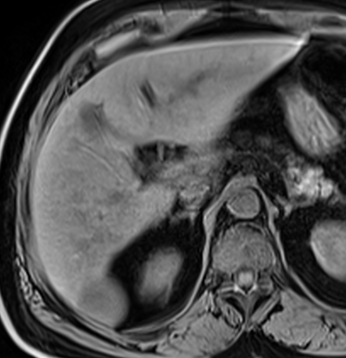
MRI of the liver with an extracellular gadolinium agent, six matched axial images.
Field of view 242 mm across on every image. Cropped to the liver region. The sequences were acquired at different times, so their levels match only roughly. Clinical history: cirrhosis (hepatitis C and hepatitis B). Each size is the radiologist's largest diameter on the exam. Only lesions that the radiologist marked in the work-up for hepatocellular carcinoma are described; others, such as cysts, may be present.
(1/6) Unenhanced T1 fat-sat. A 5.0 cm mass in segments 6 and 7 is darker than the liver on pre-contrast T1.
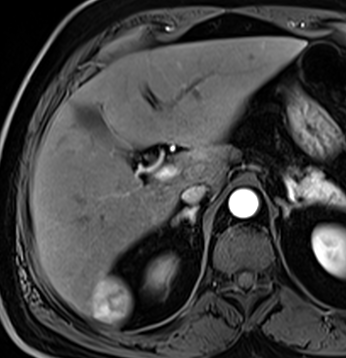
(2/6) T1 fat-sat after contrast, arterial phase. The mass is hyperenhancing in the arterial phase.
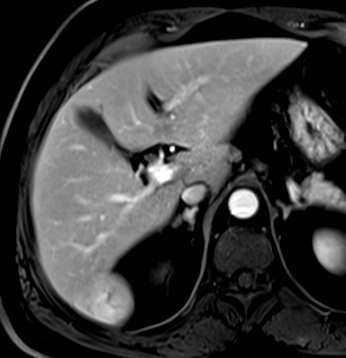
(3/6) Portal venous phase T1 with fat suppression. The mass remains hyperintense to the liver in the portal venous phase without washout.
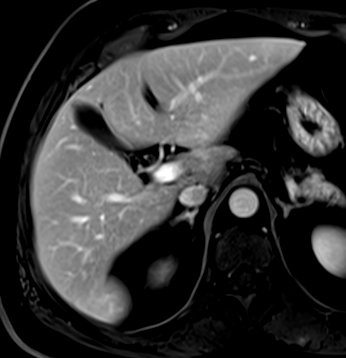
(4/6) Fat-suppressed T1, delayed phase. The mass has nearly the same signal as the liver in the delayed phase.
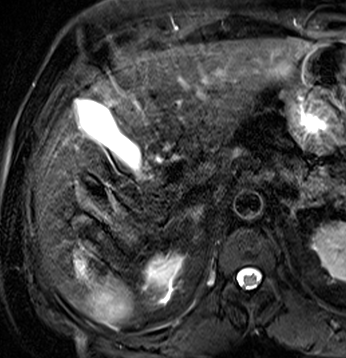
(5/6) T2 fat-sat. The mass is hyperintense on T2.
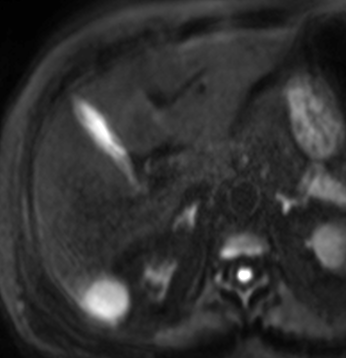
(6/6) DWI at high b-value, b600. The mass is markedly hyperintense on high b-value diffusion.
Reading: An enhancing capsule was recorded for this lesion. These views pass off its widest part.
IMPRESSION: Mass of 5.0 cm in segments 6 and 7. Major LI-RADS features recorded: arterial phase hyperenhancement and an enhancing capsule. Further features on the exam: necrosis. LI-RADS category LR-5 (definitely HCC). Diagnosed as hepatocellular carcinoma on imaging.